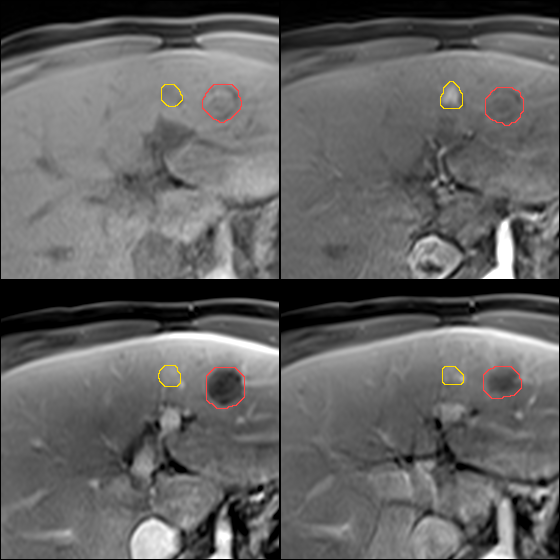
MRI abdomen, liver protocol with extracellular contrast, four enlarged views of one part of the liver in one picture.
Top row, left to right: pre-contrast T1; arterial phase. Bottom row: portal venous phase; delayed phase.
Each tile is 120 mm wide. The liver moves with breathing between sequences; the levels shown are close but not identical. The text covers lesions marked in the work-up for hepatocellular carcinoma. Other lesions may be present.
Reading: This image shows a 12 mm observation in segment II. It is hypointense on pre-contrast T1. It is hyperenhancing in the arterial phase. It has nearly the same signal as the liver in the portal venous phase and shows no capsule. It is about isointense to the liver in the delayed phase. Washout was recorded for this lesion and is subtle at most on these views.
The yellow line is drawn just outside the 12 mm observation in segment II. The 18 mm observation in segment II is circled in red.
Summary: 12 mm segment II observation. LI-RADS LR-5. Diagnosed as hepatocellular carcinoma on imaging. Another marked finding is an 18 mm segment II observation (LR-5, HCC by imaging).